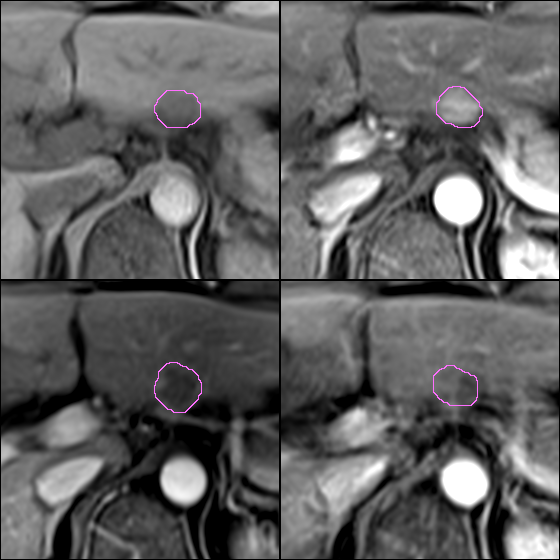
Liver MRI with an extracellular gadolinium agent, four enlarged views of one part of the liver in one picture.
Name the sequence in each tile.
Top row, left to right: pre-contrast T1; arterial phase. Bottom row: portal venous phase; delayed phase.
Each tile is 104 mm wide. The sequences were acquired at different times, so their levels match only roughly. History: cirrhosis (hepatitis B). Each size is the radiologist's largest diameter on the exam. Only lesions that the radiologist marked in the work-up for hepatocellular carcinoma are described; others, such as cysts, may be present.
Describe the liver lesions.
There is an 18 mm lesion in segment III. It is darker than the liver on pre-contrast T1. It enhances more than the liver in the arterial phase. It shows washout in the portal venous phase. It shows washout in the delayed phase. An enhancing capsule was recorded for this lesion.
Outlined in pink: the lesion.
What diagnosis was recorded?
18 mm segment III lesion. Major features: arterial phase hyperenhancement, washout and an enhancing capsule. LR-5, definitely HCC. Tissue diagnosis: moderately differentiated HCC.